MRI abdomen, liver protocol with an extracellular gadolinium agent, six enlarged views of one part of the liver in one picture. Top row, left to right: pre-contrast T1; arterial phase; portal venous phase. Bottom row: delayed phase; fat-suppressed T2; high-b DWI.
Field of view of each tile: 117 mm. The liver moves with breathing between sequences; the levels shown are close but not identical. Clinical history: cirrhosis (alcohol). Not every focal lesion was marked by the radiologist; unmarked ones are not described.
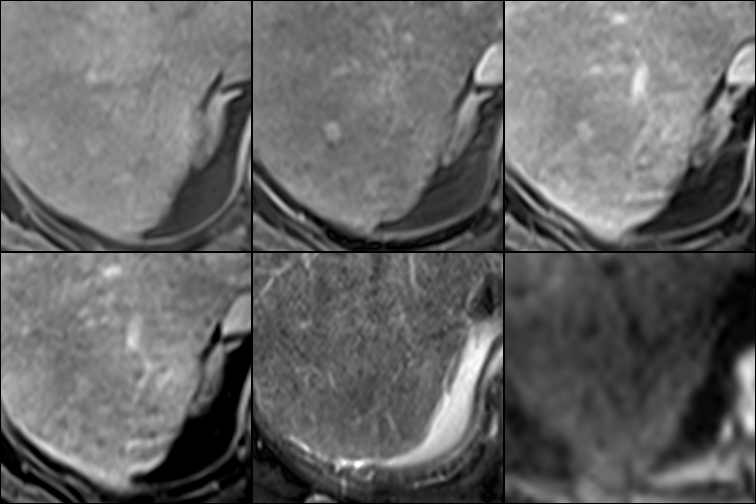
{"findings": "This image shows a nodule of 11 mm in segment VII. It enhances more than the liver in the arterial phase. It stays brighter than the liver in the portal venous phase (no washout) and has no enhancing capsule. It has no correlate on pre-contrast T1, in the delayed phase, on T2 or on high b-value diffusion. It is small, is seen only after contrast and enhances in the arterial phase without washout, which fits nodule-like arterial phase hyperenhancement (NAPH).",
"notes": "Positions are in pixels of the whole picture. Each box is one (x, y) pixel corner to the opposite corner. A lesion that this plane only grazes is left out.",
"position": "On the arterial phase tile, the nodule lies within (323, 122) to (340, 142).", "impression": "Nodule of 11 mm in segment VII. Major LI-RADS features recorded: arterial phase hyperenhancement. LI-RADS LR-3. Recorded as a presumed dysplastic nodule; not diagnosed as HCC."}